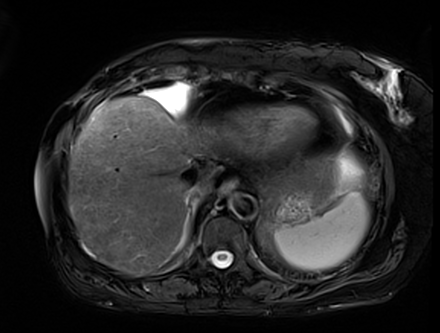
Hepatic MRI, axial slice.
T2 fat-sat.
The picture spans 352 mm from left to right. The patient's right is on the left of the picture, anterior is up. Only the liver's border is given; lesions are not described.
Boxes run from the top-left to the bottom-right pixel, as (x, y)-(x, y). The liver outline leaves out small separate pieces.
Bounding box of the liver: (74, 99)-(188, 271). A separate part of the liver in this plane: (264, 163)-(335, 197).